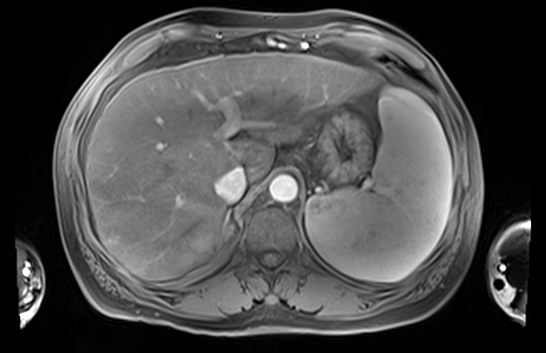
Liver MRI, axial slice.
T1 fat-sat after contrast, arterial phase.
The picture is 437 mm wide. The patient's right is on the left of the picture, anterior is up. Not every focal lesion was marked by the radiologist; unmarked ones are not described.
Reading: This image shows a 13 mm observation in segment 7. It enhances more than the liver in the arterial phase.
Summary: Reading of the full exam: LI-RADS LR-5. HCC by imaging criteria.